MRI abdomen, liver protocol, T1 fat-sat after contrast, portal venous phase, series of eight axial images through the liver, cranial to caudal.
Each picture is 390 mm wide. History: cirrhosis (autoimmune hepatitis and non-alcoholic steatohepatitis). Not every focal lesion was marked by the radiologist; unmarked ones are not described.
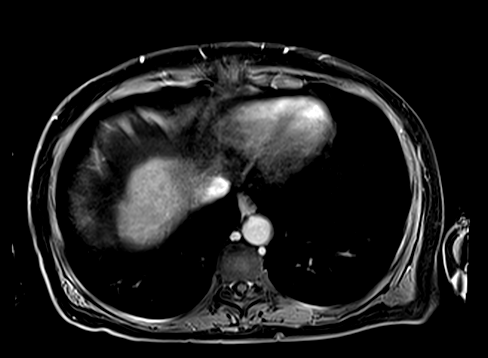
Image 1
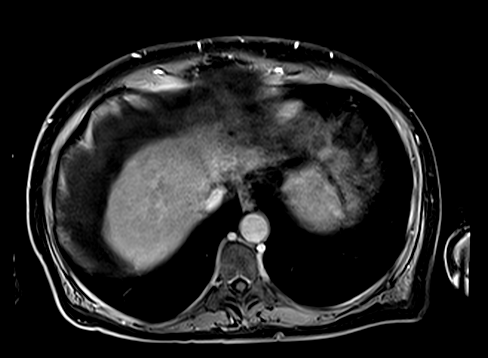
Image 2
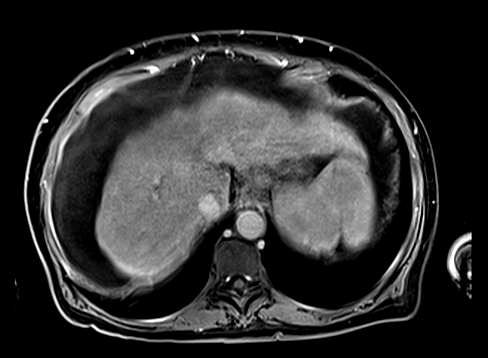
Image 3
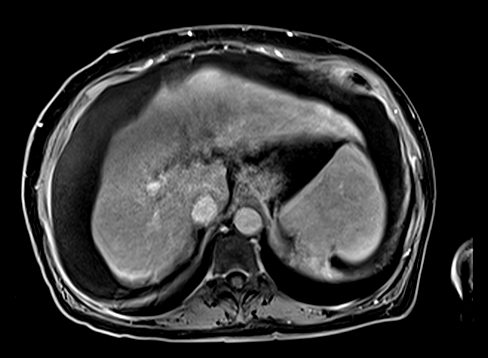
Image 4
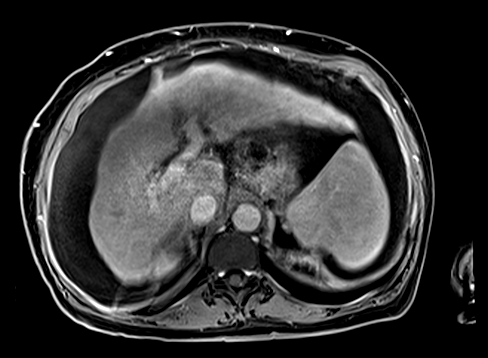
Image 5: A 15 mm nodule in segment 6 shows washout in the portal venous phase. An 18 mm nodule in segment 3 has nearly the same signal as the liver in the portal venous phase and has no enhancing capsule.
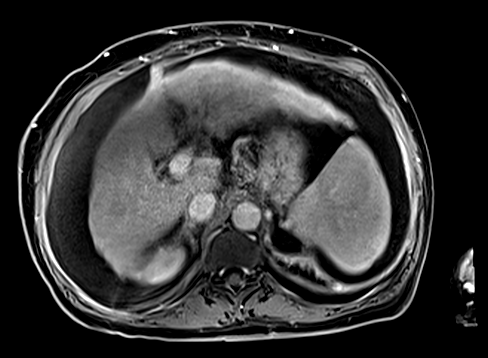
Image 6: The nodule in segment 6 is seen again. The nodule in segment 3 is seen again.
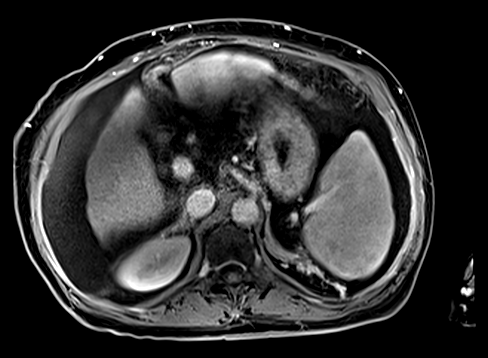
Image 7
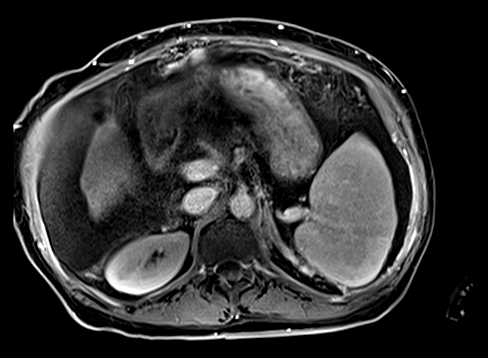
Image 8
Impression: Marked on the whole exam (two): 18 mm nodule in segment 3, LR-5, HCC by imaging; 15 mm segment 6 nodule, LR-5, HCC by imaging. Multiple tumors, early stage by the Barcelona criteria. The radiologist recorded moderate cirrhotic distortion, a nodular contour and varices as a sign of portal hypertension.